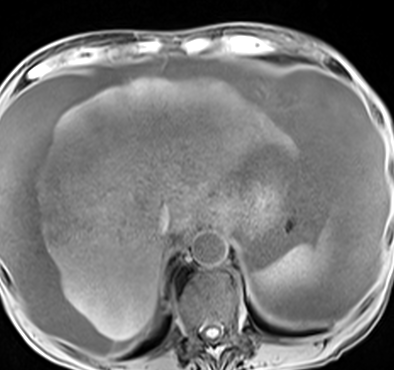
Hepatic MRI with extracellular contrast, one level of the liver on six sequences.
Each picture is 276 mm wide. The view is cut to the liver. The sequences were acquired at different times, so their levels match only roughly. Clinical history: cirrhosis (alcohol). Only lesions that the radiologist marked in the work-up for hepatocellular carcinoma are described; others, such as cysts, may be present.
(1/6) Pre-contrast T1 with fat suppression.
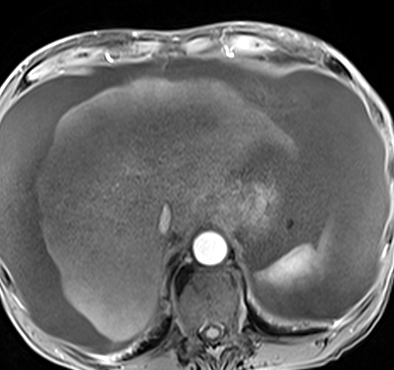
(2/6) Fat-suppressed T1, arterial phase.
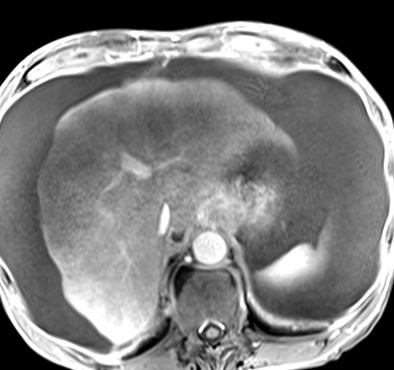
(3/6) T1 fat-sat after contrast, portal venous phase.
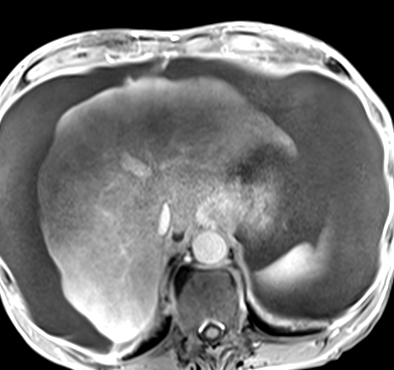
(4/6) T1 fat-sat after contrast, delayed phase.
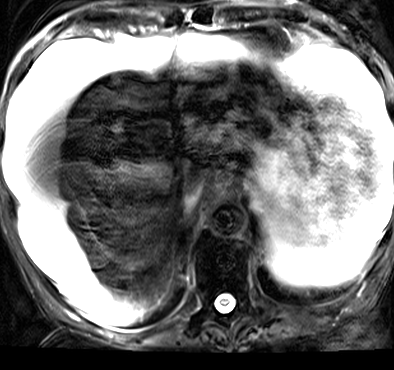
(5/6) T2 fat-sat.
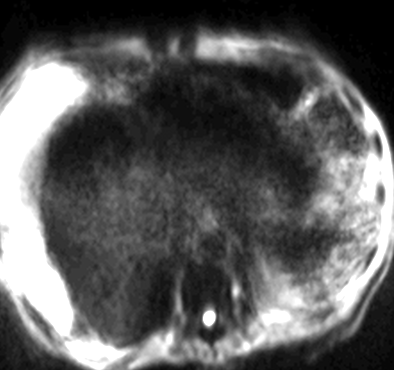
(6/6) DWI at high b-value, b600.
This patient had no HCC.